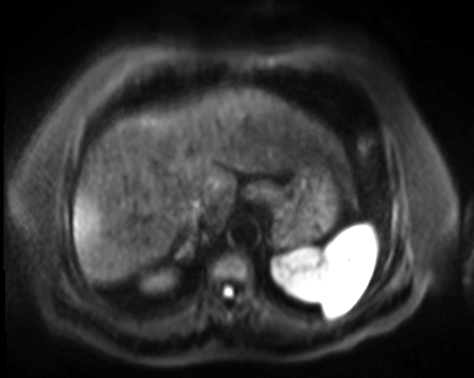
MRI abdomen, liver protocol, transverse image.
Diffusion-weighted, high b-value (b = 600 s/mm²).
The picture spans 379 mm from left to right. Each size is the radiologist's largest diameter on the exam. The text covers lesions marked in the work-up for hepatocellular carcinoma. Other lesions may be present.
FINDINGS: A 6.3 cm mass in segments 5, 6, 7 and 8 is seen. It is brighter than the liver on high b-value diffusion. It is cut away from its widest part here.
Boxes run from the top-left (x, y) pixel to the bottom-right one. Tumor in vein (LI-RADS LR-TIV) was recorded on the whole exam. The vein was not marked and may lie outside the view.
Position of the mass: (74, 198) to (99, 243).
Impression: Biopsy showed hepatocellular carcinoma.